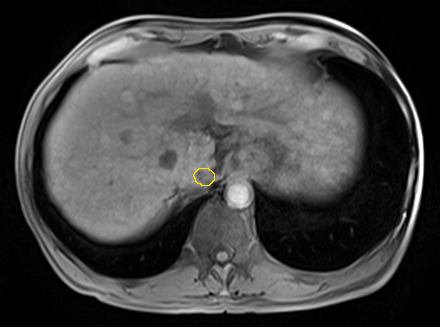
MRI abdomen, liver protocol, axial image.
Pre-contrast T1 with fat suppression.
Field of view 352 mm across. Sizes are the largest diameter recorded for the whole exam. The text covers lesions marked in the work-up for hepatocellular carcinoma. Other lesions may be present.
A nodule of 17 mm in segment 1 is seen. It is visible on pre-contrast T1.
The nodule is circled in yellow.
Reading of the full exam: LI-RADS category LR-5 (definitely HCC). Diagnosed as hepatocellular carcinoma on imaging.